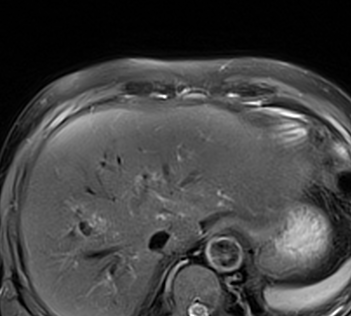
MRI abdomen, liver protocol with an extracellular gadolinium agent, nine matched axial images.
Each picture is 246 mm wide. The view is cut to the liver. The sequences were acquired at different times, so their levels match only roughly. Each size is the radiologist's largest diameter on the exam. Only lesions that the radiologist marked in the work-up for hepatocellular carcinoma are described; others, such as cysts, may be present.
Image 1 of 9: T2 with fat suppression.
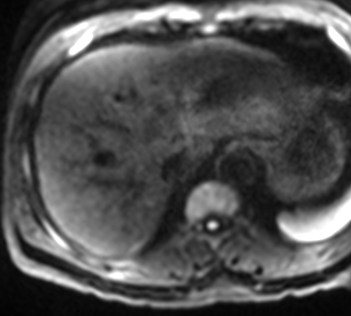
Image 2 of 9: Diffusion-weighted, high b-value, b800.
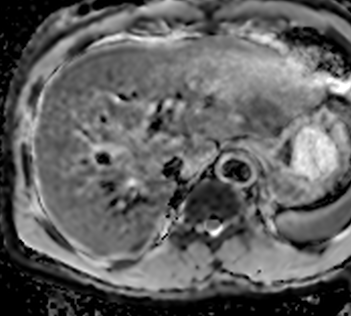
Image 3 of 9: ADC map.
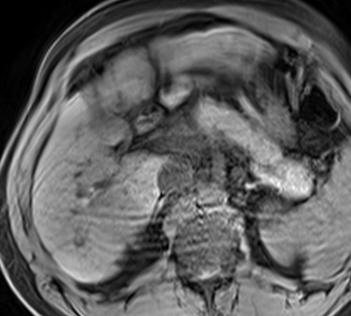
Image 4 of 9: Fat-suppressed T1 before contrast.
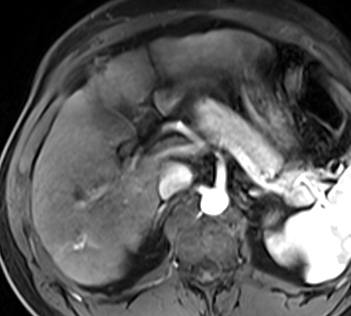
Image 5 of 9: First of three arterial acquisitions.
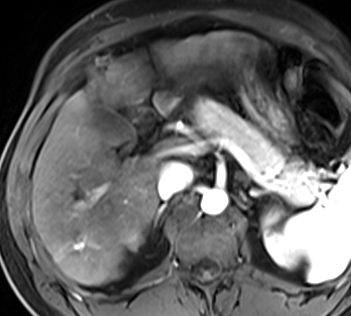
Image 6 of 9: Arterial phase, second of three in one breath-hold.
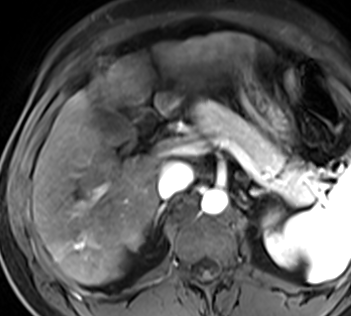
Image 7 of 9: Third of three arterial acquisitions.
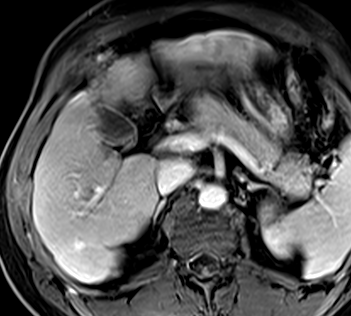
Image 8 of 9: Portal venous phase T1 with fat suppression.
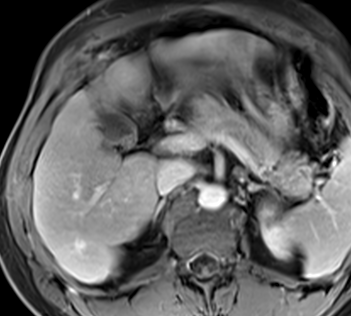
Image 9 of 9: Delayed phase T1 with fat suppression.
Impression: No hepatocellular carcinoma was diagnosed in this patient. The liver is cirrhotic.